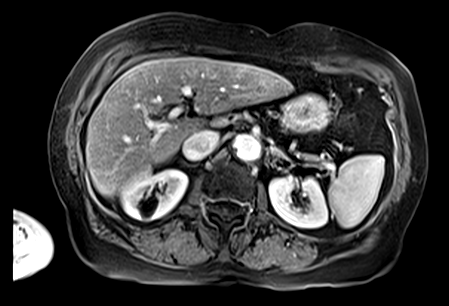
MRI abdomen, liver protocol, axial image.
Portal venous phase T1 with fat suppression.
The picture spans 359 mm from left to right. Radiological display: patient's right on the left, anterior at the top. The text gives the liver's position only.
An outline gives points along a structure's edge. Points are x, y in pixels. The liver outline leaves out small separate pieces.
Liver outline: (169, 54) (184, 54) (196, 60) (224, 60) (228, 63) (257, 66) (268, 71) (280, 72) (294, 87) (288, 92) (280, 95) (276, 95) (262, 101) (252, 102) (243, 107) (236, 108) (232, 111) (226, 111) (224, 113) (195, 113) (190, 107) (185, 107) (178, 114) (166, 116) (166, 118) (202, 120) (209, 125) (205, 130) (206, 132) (194, 135) (187, 139) (175, 154) (172, 162) (153, 163) (152, 165) (156, 170) (152, 174) (140, 180) (136, 184) (119, 191) (117, 193) (117, 199) (111, 200) (98, 186) (93, 175) (92, 168) (87, 160) (87, 129) (89, 127) (90, 116) (104, 91) (117, 75) (126, 69).